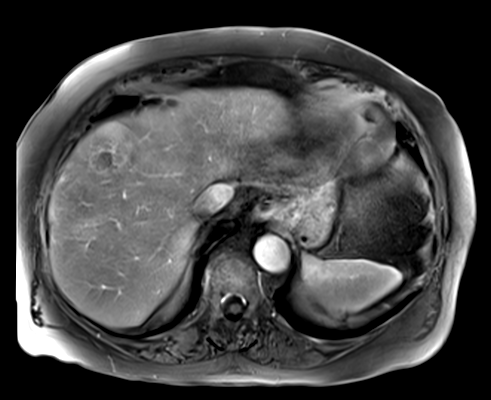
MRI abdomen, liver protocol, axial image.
T1 fat-sat after contrast, portal venous phase.
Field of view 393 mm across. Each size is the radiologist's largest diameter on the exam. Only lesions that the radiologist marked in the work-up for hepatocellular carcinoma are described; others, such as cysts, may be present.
- Findings: There is a 57 mm segment VIII lesion. It is partly darker than the liver in the portal venous phase (subtle washout). It is cut away from its widest part here. The radiologist also recorded an enhancing capsule in the portal venous phase.
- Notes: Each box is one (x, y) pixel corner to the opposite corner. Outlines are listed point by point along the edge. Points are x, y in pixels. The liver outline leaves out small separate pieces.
- Position: Bounding box of the lesion: (87, 132) to (135, 177).
- Impression: Reading of the full exam: LI-RADS LR-5. HCC by imaging criteria.
The outline of the liver runs through 190,90 261,90 263,92 272,93 281,99 303,120 304,127 302,140 297,153 293,157 282,162 256,169 249,174 236,178 220,191 213,203 199,218 199,226 195,234 195,239 184,259 180,273 177,276 173,287 159,304 159,307 156,310 156,315 150,321 139,327 110,327 108,325 102,325 90,319 71,304 58,287 53,274 52,248 50,246 50,224 52,222 53,198 55,196 56,180 58,178 59,168 64,155 71,145 101,121 149,105 174,93 188,92.